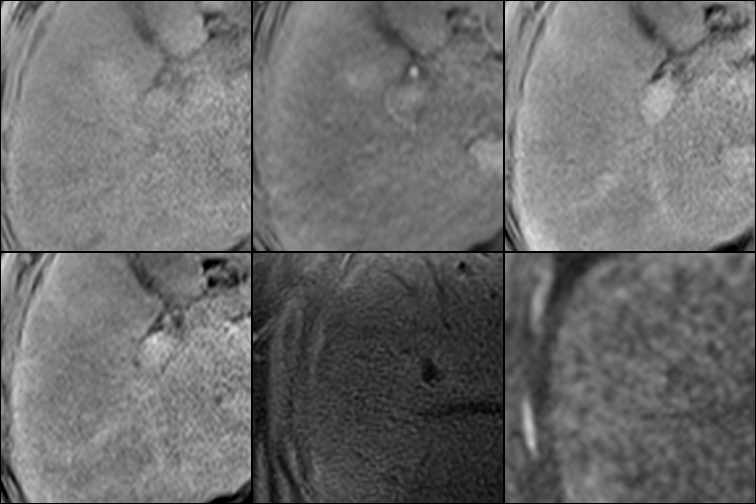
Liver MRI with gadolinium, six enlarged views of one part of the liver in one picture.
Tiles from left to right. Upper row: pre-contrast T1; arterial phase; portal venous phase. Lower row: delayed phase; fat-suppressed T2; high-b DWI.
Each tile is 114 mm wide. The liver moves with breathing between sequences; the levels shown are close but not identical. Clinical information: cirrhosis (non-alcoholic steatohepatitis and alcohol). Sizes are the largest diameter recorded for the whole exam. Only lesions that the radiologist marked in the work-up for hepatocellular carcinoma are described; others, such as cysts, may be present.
Reading: This image shows a 1.8 cm segment V nodule. It has high signal on pre-contrast T1. It is hyperintense in the arterial phase. It is not visible in the portal venous phase, in the delayed phase, on T2 or on high b-value diffusion.
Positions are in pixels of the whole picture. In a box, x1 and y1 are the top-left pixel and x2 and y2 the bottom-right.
On the pre-contrast T1 tile, the nodule lies within x1=95 y1=65 x2=126 y2=90. On the arterial phase tile, the nodule lies within x1=348 y1=61 x2=376 y2=84.
Summary: Nodule of 1.8 cm in segment V. Major LI-RADS features recorded: arterial phase hyperenhancement. LR-3 (intermediate probability of malignancy). Biopsy showed well differentiated hepatocellular carcinoma.